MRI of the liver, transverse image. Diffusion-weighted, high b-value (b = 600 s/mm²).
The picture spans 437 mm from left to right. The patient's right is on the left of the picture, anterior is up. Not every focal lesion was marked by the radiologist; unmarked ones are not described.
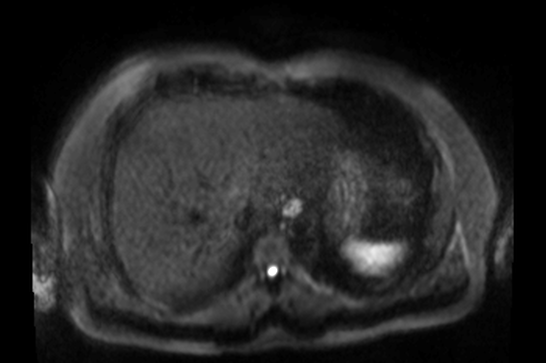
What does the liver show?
No hepatocellular carcinoma was diagnosed in this patient. Known cirrhosis.